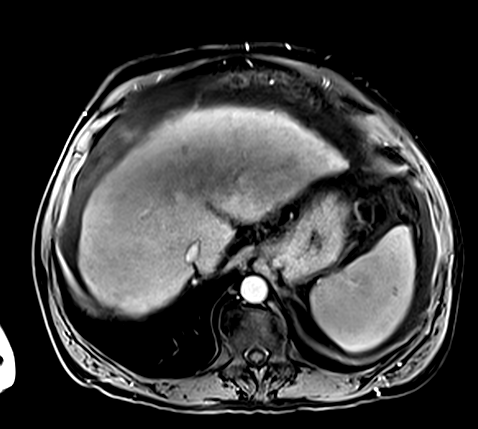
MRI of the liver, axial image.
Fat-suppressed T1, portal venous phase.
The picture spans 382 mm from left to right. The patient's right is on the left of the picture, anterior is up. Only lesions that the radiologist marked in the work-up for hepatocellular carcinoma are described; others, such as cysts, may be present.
Description: There is a 15 mm observation in segment 7. It is about isointense to the liver in the portal venous phase. It is cut away from its widest part here.
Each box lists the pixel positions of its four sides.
The observation lies within left=134, top=243, right=144, bottom=254.
Impression: Reading of the full exam: LI-RADS category LR-5 (definitely HCC). Tissue diagnosis: moderately differentiated HCC.